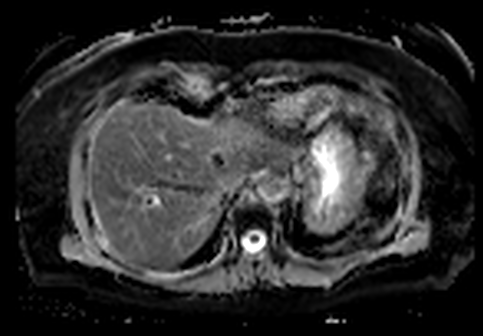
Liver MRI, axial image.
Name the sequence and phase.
ADC map.
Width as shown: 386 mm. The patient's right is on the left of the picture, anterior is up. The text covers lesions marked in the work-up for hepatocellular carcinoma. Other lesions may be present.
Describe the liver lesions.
This patient had no HCC. Chronic liver disease without cirrhosis.